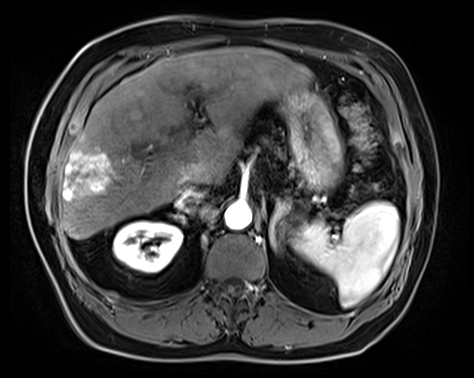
Liver MRI, axial slice.
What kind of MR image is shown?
Fat-suppressed T1, arterial phase.
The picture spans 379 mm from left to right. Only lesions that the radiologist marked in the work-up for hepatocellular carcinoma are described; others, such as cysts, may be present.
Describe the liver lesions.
This image shows a mass of 6.3 cm in segments 5, 6, 7 and 8. It enhances more than the liver in the arterial phase.
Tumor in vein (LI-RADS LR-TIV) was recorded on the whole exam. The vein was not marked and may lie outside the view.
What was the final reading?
Biopsy showed hepatocellular carcinoma.